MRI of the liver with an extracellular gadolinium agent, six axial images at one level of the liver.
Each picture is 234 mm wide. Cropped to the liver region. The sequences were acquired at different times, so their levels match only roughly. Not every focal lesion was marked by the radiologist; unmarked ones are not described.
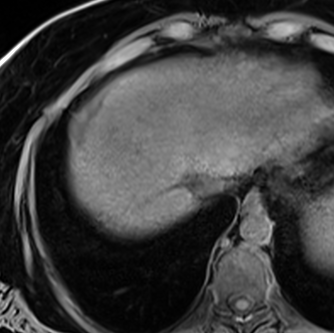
Image 1 of 6: Fat-suppressed T1 before contrast.
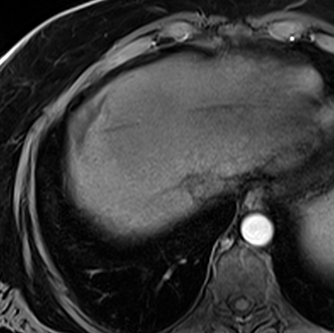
Image 2 of 6: Arterial phase T1 with fat suppression.
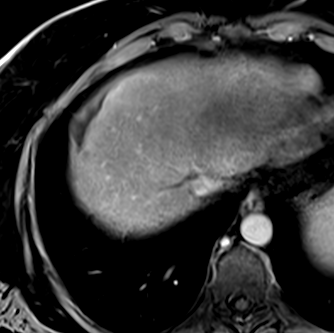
Image 3 of 6: Fat-suppressed T1, portal venous phase.
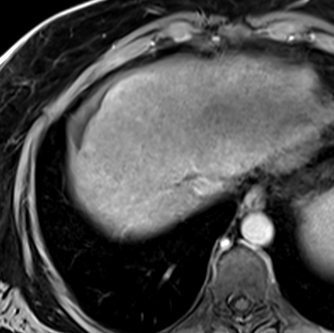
Image 4 of 6: Fat-suppressed T1, delayed phase.
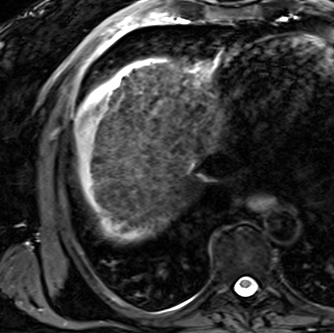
Image 5 of 6: T2 with fat suppression.
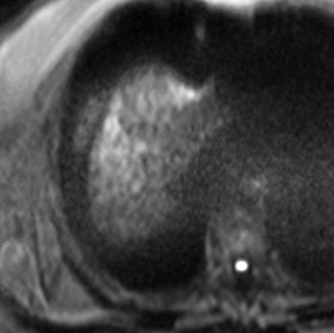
Image 6 of 6: Diffusion-weighted, high b-value (b = 800).
Summary: No hepatocellular carcinoma was diagnosed in this patient. The liver is cirrhotic.